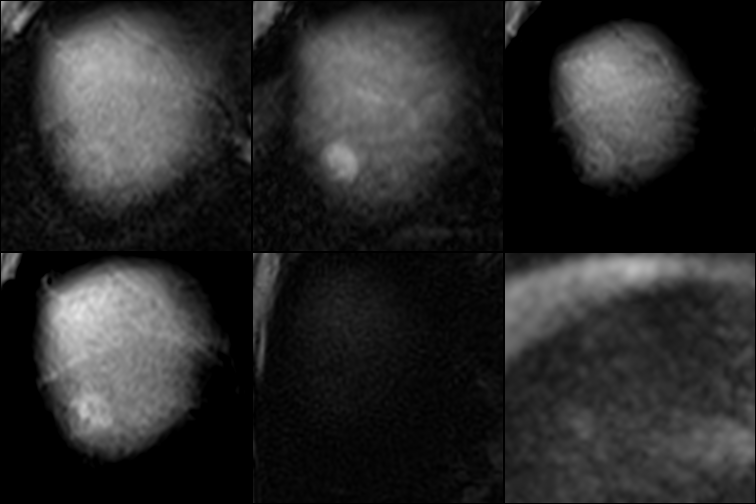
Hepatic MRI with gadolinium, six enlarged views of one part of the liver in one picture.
Top row, left to right: pre-contrast T1; arterial phase; portal venous phase. Bottom row: delayed phase; fat-suppressed T2; high-b DWI.
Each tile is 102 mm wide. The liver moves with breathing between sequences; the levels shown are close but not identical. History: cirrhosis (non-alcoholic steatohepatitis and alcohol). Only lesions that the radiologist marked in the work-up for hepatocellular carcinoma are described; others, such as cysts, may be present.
This image shows a 1.9 cm segment VIII lesion. It is hyperenhancing in the arterial phase. It is darker than the liver in the portal venous phase (washout) and has no enhancing capsule. It is brighter than the liver in the delayed phase. It has no correlate on pre-contrast T1, on T2 or on high b-value diffusion.
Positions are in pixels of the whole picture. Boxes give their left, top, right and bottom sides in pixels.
Position of the lesion on the delayed phase tile: left=70, top=398, right=112, bottom=433. Major LI-RADS features recorded: arterial phase hyperenhancement and washout. LI-RADS LR-4. The major features alone would give LR-5; the radiologist chose one step lower. The radiologist's working diagnosis was a dysplastic nodule.